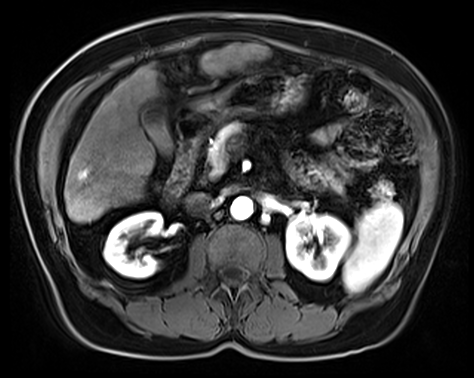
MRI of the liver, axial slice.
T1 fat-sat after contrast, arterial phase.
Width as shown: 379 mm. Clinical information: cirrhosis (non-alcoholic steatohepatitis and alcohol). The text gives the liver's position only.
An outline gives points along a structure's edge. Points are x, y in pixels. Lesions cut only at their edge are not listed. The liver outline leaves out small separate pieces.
The outline of the liver runs through (146, 70) (156, 70) (154, 87) (157, 94) (145, 95) (138, 101) (135, 108) (135, 122) (137, 124) (137, 128) (151, 148) (151, 167) (144, 174) (144, 189) (142, 195) (138, 202) (116, 202) (110, 205) (95, 220) (75, 220) (69, 215) (66, 209) (65, 187) (68, 169) (85, 139) (92, 121) (111, 95) (123, 83). A separate part of the liver in this plane: (234, 46) (254, 46) (268, 50) (269, 53) (264, 57) (246, 58) (239, 67) (231, 70) (205, 70) (201, 66) (200, 62) (206, 55) (218, 55).